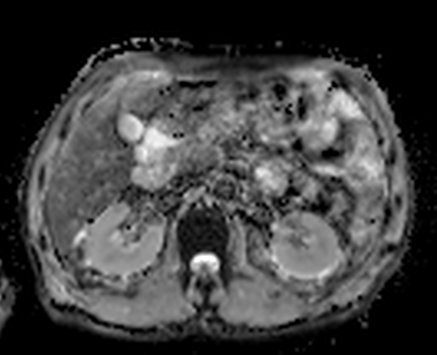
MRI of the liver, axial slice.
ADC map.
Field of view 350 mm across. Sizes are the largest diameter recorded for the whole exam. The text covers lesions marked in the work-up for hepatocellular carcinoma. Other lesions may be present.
{"impression": "This patient had no HCC. No cirrhosis was recorded."}